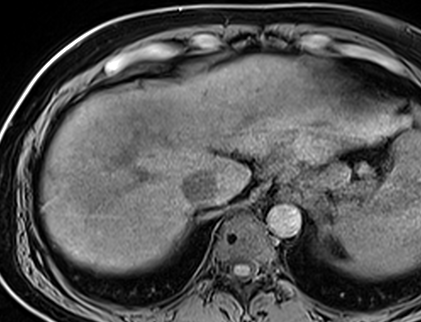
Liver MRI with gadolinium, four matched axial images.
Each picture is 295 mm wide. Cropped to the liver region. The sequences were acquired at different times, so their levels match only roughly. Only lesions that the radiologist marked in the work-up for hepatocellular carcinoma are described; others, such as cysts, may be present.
(1/4) Pre-contrast T1 with fat suppression. A lesion of 37 mm in segment 2 has nearly the same signal as the liver on pre-contrast T1.
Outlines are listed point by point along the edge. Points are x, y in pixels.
Outline of the lesion: (317, 126) (329, 126) (336, 132) (339, 140) (339, 149) (333, 157) (324, 163) (308, 163) (303, 161) (296, 154) (293, 149) (293, 142) (302, 131).
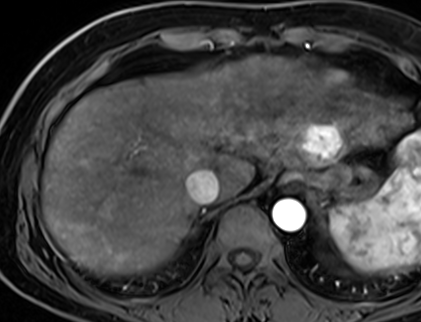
(2/4) Fat-suppressed T1, arterial phase. The lesion enhances more than the liver in the arterial phase. Outline of the lesion: (310, 125) (333, 126) (339, 134) (344, 148) (335, 161) (328, 164) (317, 165) (307, 161) (303, 156) (298, 147) (298, 138) (300, 133).
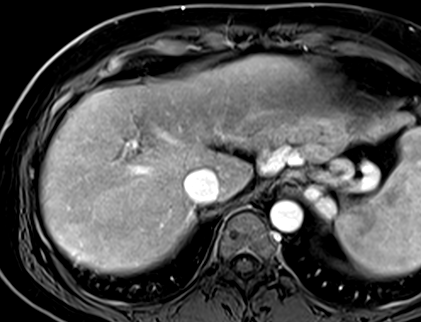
(3/4) Fat-suppressed T1, portal venous phase. The lesion is brighter than the liver in the portal venous phase and has no enhancing capsule. The outline of the lesion runs through (313, 120) (326, 120) (328, 122) (333, 122) (342, 129) (345, 137) (342, 149) (323, 162) (308, 160) (297, 146) (297, 134) (299, 129).
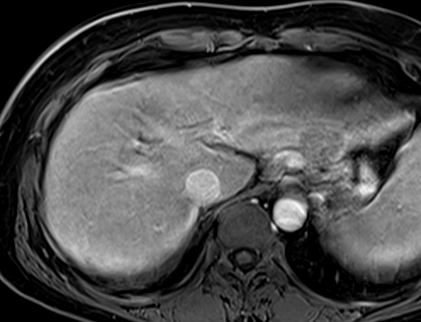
(4/4) Delayed phase T1 with fat suppression. The lesion has nearly the same signal as the liver in the delayed phase. The outline of the lesion runs through (314, 123) (327, 123) (341, 130) (345, 134) (347, 144) (340, 158) (335, 161) (312, 161) (299, 151) (297, 148) (297, 135) (303, 128) (309, 127).
Washout was recorded for this lesion and is subtle at most on these images. Major features: arterial phase hyperenhancement and washout. LI-RADS category LR-5 (definitely HCC). Diagnosed as hepatocellular carcinoma on imaging.